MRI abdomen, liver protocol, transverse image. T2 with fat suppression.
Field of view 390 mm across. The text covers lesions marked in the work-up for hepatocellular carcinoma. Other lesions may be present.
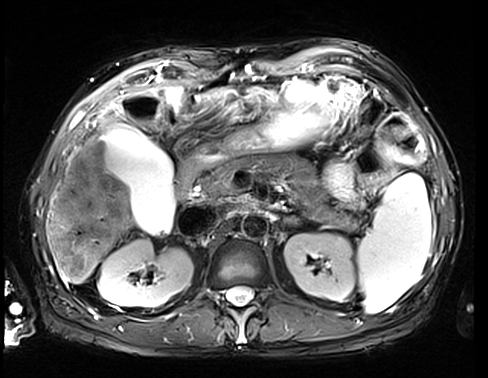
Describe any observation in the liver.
No HCC was found on this exam. The liver is cirrhotic.